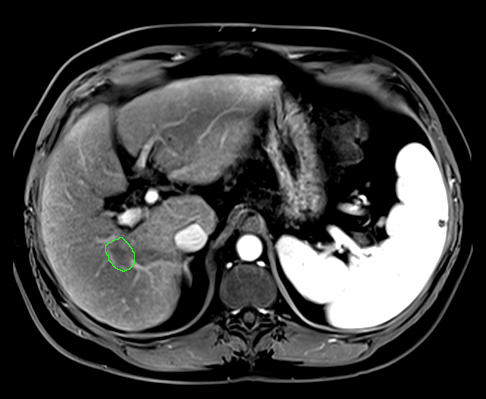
MRI of the liver, transverse image.
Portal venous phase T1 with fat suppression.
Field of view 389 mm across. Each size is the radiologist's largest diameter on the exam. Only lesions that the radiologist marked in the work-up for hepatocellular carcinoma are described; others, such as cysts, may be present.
FINDINGS: There is a 2.9 cm segment VII lesion. It washes out in the portal venous phase and is bordered by an enhancing capsule.
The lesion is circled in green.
Summary: With all sequences, the radiologist's category is LR-5, definitely HCC. Diagnosed as hepatocellular carcinoma on imaging.